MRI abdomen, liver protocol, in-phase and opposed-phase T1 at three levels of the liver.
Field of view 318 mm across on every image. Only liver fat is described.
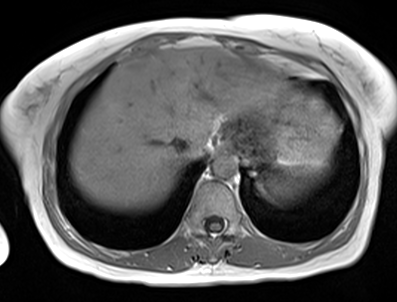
1. T1 in-phase.
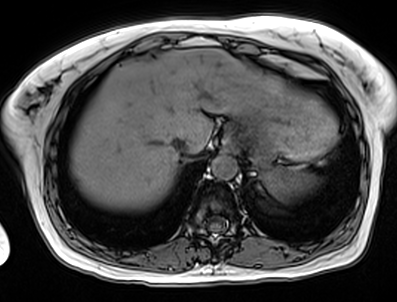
2. T1 out-of-phase.
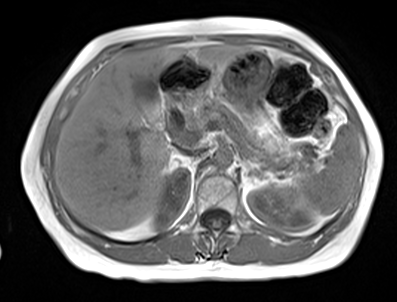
3. In-phase T1.
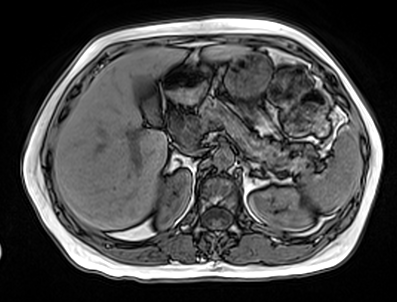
4. T1 out-of-phase.
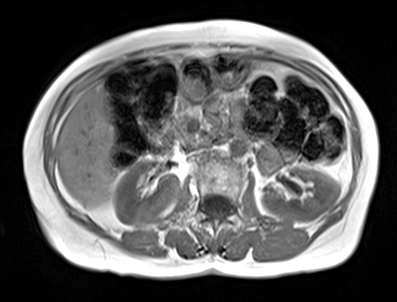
5. In-phase T1.
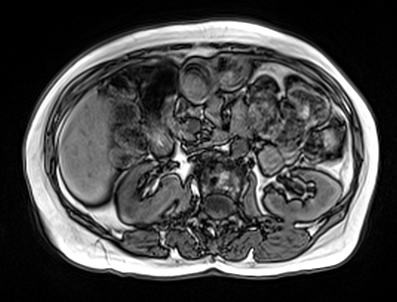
6. T1 out-of-phase.
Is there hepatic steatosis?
No hepatic steatosis was recorded. The liver keeps its signal on the opposed-phase images.